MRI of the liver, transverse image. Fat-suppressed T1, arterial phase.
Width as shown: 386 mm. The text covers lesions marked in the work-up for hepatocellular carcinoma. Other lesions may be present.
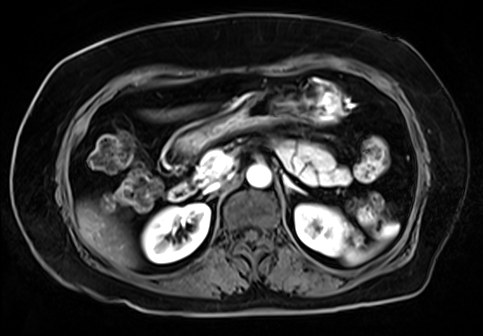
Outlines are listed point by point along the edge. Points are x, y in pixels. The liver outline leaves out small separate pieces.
Liver outline: (83, 205) (93, 207) (95, 211) (108, 217) (121, 228) (127, 237) (135, 258) (134, 264) (131, 265) (126, 262) (121, 262) (97, 246) (87, 236) (82, 229) (79, 220) (78, 210) (80, 206). A separate part of the liver in this plane: (193, 107) (203, 107) (169, 119) (154, 118) (147, 112) (174, 112).